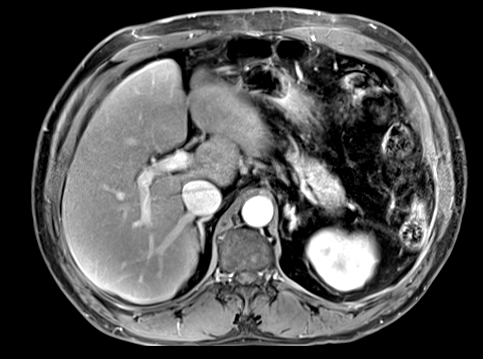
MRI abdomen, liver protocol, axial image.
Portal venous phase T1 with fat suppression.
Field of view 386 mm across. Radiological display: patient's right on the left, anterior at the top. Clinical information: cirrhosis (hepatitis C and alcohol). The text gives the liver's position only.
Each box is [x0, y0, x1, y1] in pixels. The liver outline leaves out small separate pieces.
Bounding box of the liver: [66, 62, 264, 298].